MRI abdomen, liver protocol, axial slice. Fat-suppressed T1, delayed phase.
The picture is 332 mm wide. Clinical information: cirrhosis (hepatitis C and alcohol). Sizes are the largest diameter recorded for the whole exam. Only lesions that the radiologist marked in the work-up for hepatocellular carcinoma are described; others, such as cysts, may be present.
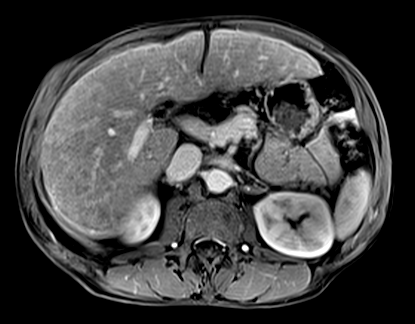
Reading: This image shows a 2.2 cm segment 5 lesion. It is partly darker than the liver in the delayed phase (subtle washout) and has an enhancing capsule. This slice passes off its center.
Summary: On the whole exam it was read as LI-RADS category LR-5 (definitely HCC). Biopsy: poorly differentiated hepatocellular carcinoma.